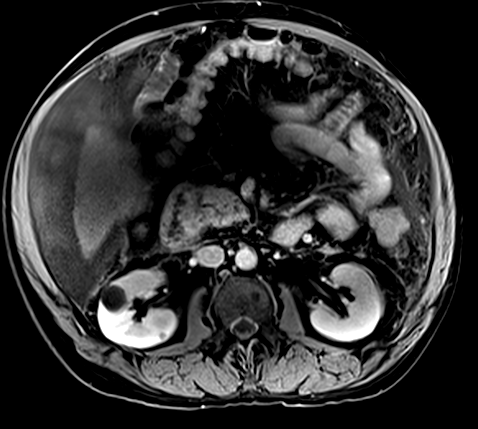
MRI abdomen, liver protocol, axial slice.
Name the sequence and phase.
Portal venous phase T1 with fat suppression.
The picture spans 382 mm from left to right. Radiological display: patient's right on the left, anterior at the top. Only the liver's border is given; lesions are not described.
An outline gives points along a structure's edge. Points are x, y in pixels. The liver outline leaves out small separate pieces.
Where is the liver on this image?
The liver's border passes through 95,128 97,130 107,130 114,138 126,159 139,173 149,195 149,203 146,208 140,211 127,213 110,221 99,237 94,249 88,254 77,228 77,193 79,191 82,164 84,162 87,144 91,137 92,130.